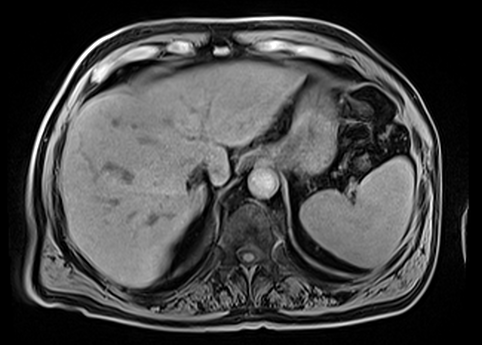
Hepatic MRI, transverse image.
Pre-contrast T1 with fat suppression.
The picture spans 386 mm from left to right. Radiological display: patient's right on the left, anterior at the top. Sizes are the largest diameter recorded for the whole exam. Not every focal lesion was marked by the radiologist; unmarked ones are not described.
No HCC was found on this exam. Background: cirrhosis.